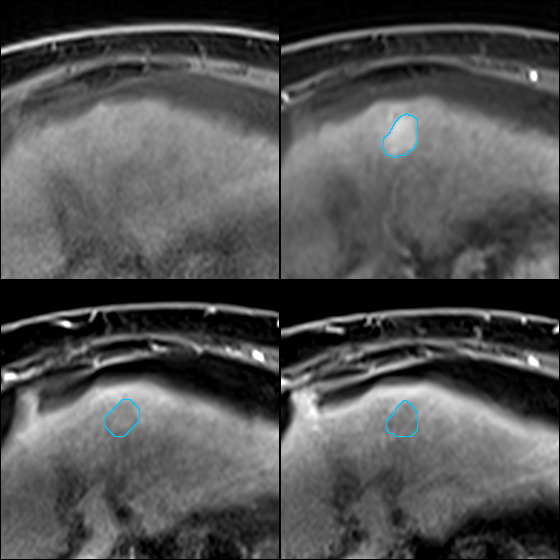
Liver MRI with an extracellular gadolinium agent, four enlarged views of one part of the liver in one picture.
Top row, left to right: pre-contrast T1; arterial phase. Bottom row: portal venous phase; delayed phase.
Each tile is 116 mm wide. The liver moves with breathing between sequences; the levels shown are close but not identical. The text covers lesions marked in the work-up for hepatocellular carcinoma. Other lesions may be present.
Reading: An 18 mm lesion in segment 3 is seen. It enhances more than the liver in the arterial phase. It is about isointense to the liver in the portal venous phase and shows no capsule. It shows subtle washout in the delayed phase. It is not visible on pre-contrast T1.
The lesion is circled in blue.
Impression: Lesion of 18 mm in segment 3. Major features: arterial phase hyperenhancement and washout. LR-5, definitely HCC. Diagnosed as hepatocellular carcinoma on imaging.